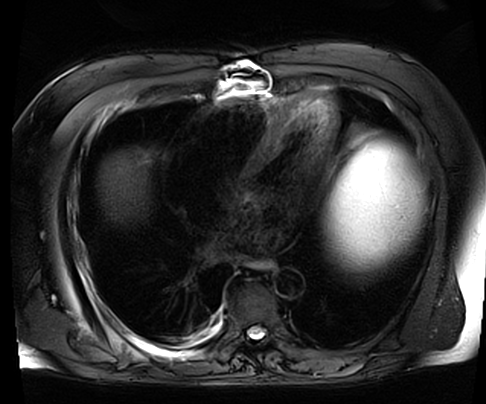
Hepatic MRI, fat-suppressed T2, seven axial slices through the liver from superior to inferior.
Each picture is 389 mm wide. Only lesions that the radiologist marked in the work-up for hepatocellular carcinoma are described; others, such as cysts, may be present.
Image 1 of 7
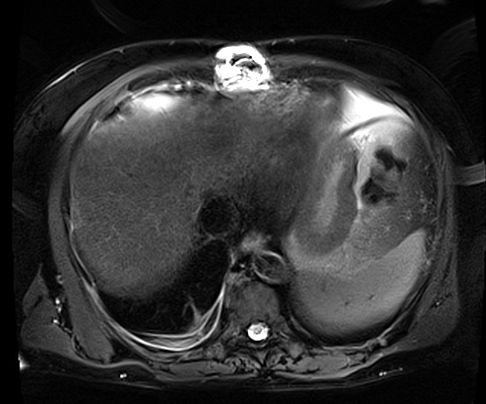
Image 2 of 7
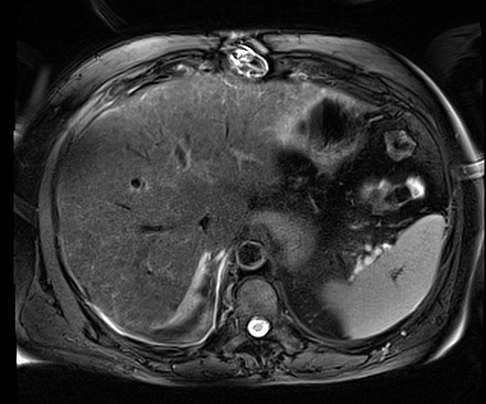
Image 3 of 7
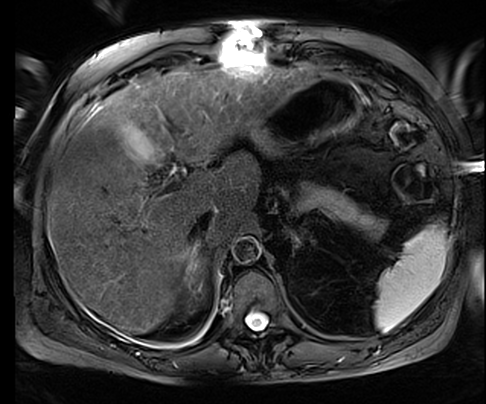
Image 4 of 7
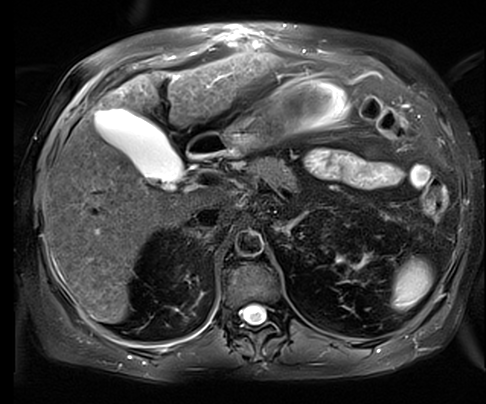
Image 5 of 7
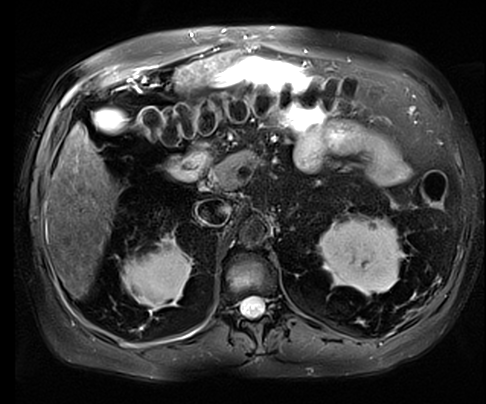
Image 6 of 7
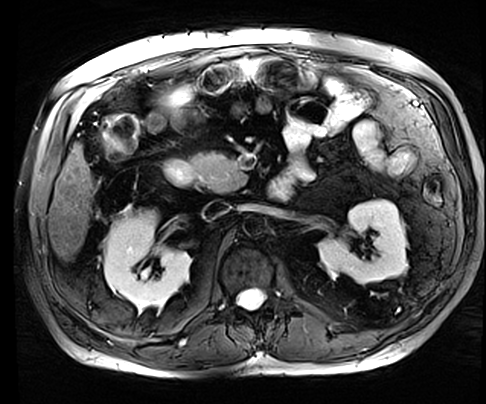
Image 7 of 7
This patient had no HCC. The liver is cirrhotic.